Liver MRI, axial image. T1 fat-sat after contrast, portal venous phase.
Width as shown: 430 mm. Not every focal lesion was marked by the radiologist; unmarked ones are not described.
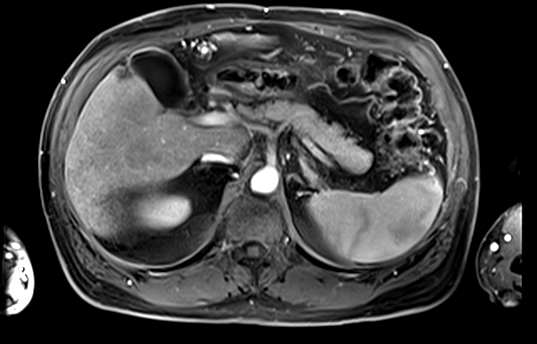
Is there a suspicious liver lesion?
This image shows a 34 mm observation in segment V. It shows washout in the portal venous phase. An enhancing capsule in the portal venous phase was recorded for this lesion.
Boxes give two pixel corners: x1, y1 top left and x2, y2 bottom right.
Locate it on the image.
Position of the observation: x1=124 y1=138 x2=162 y2=170.